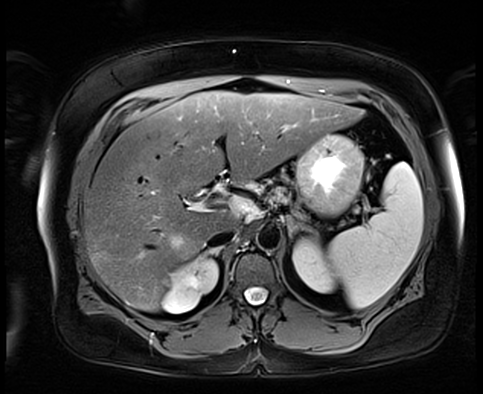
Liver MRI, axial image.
T2 with fat suppression.
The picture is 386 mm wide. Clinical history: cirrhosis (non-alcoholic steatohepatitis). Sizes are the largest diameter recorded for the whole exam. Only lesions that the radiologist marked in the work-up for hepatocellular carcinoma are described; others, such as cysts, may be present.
Summary: This patient had no HCC.